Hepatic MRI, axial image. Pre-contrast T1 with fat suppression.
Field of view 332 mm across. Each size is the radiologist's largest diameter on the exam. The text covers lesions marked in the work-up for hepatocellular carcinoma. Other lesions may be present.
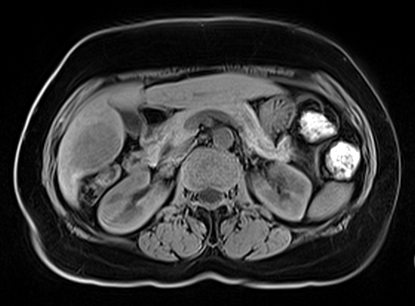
Reading: There is a 47 mm segment 5 lesion. It is hypointense on pre-contrast T1.